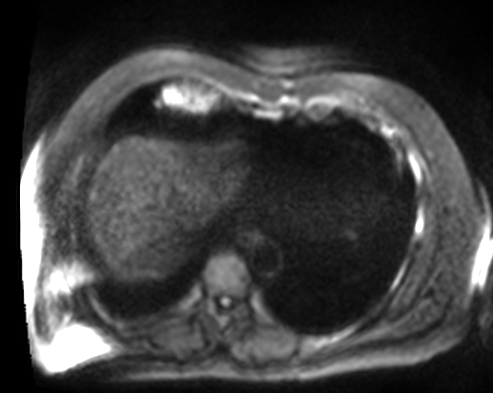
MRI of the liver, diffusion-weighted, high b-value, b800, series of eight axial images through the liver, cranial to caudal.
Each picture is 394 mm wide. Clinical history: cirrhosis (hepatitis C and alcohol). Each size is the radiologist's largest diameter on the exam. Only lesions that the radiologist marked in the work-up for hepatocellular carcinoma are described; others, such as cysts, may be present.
Image 1
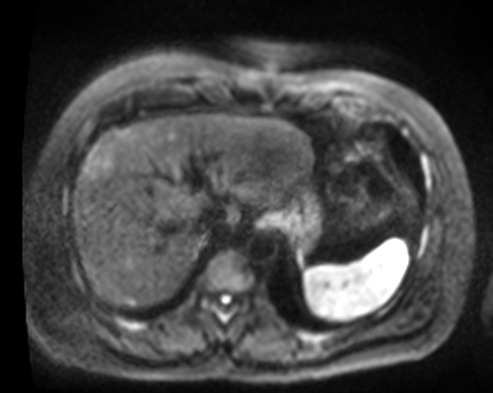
Image 2: A 35 mm mass in segment 8 has high signal on high b-value diffusion. A 9 mm segment 4 nodule is hyperintense on high b-value diffusion.
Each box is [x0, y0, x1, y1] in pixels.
Position of the 35 mm mass in segment 8: [82, 153, 115, 180]. The nodule in segment 4 lies within [168, 133, 174, 141].
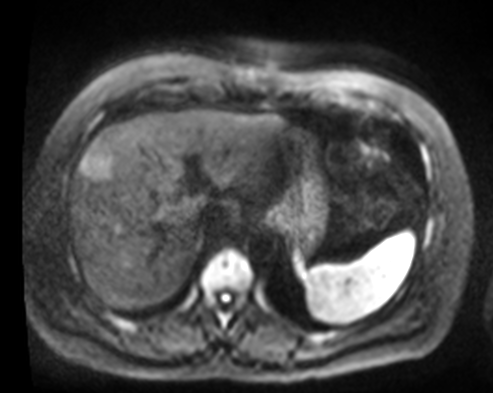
Image 3: The 35 mm mass in segment 8 is seen again. The 35 mm mass in segment 8 lies within [80, 153, 114, 180]. A 9 mm nodule in segment 8 is brighter than the liver on high b-value diffusion. Bounding box of the 9 mm nodule in segment 8: [116, 223, 120, 232].
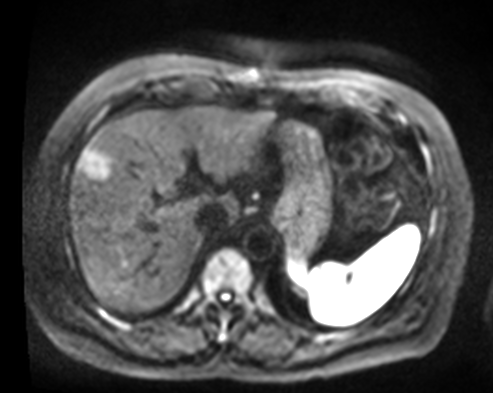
Image 4: The 35 mm mass in segment 8 is seen again. Bounding box of the 35 mm mass in segment 8: [76, 150, 111, 180].
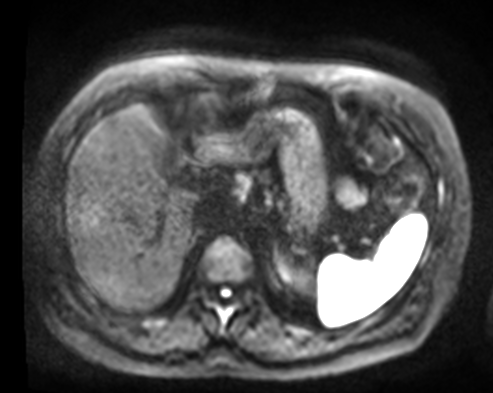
Image 5
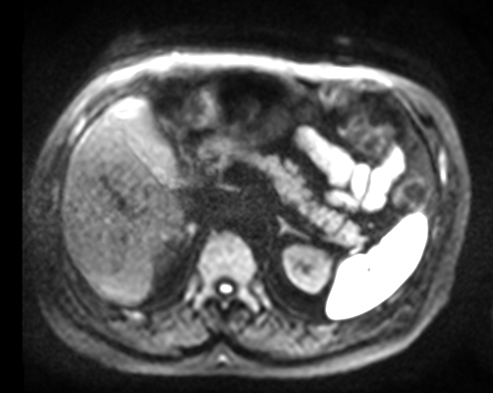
Image 6
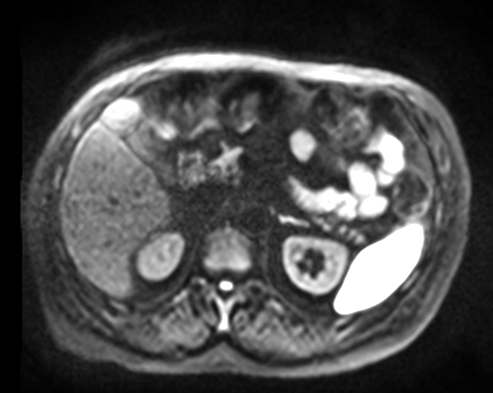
Image 7
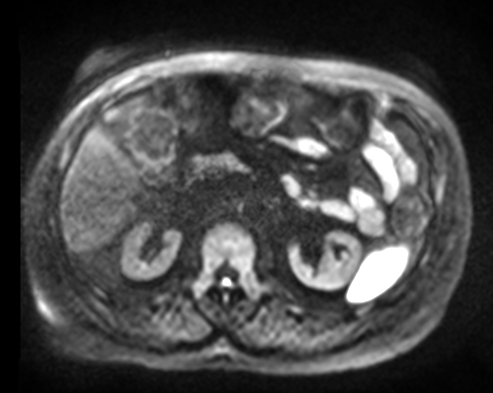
Image 8
Three lesions marked on this exam: 9 mm nodule in segment 4, LR-4, presumed dysplastic nodule; mass of 35 mm in segment 8, LR-5, biopsy-proven HCC; 9 mm segment 8 nodule, LR-4, presumed dysplastic nodule. Recorded pattern: single tumor; Barcelona criteria: early stage. Background liver as recorded for the exam: moderate cirrhotic distortion.